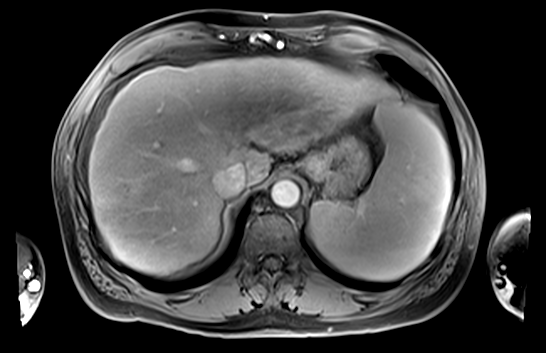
MRI abdomen, liver protocol, transverse image.
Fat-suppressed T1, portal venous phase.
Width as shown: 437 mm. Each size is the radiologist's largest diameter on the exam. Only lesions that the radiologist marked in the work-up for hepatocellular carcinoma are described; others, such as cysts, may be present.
- Findings: There is an 18 mm segment VII lesion. It is about isointense to the liver in the portal venous phase. An enhancing capsule in the portal venous phase was recorded for this lesion. Washout in the portal venous phase was recorded for this lesion and is subtle at most on this image.
- Impression: Reading of the full exam: LR-5, definitely HCC. HCC by imaging criteria.